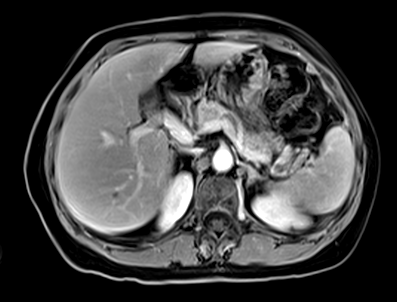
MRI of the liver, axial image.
Fat-suppressed T1, delayed phase.
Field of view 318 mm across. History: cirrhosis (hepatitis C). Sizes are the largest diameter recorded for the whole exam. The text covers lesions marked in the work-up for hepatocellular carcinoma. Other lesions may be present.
Description: This image shows a 14 mm observation in segment VI. It is darker than the liver in the delayed phase (washout). This slice passes off its center.
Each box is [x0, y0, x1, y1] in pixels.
The observation lies within [111, 190, 120, 200].